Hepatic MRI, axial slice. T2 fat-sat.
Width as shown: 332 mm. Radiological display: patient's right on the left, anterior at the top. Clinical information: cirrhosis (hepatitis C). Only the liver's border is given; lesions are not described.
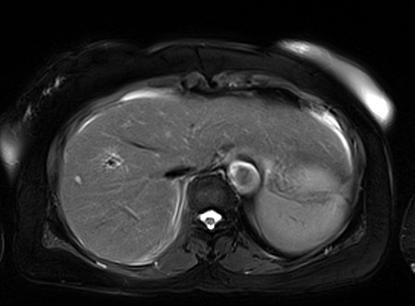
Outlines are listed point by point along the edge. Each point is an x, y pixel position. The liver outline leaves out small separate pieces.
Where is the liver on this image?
The outline of the liver runs through 222,97 235,97 239,100 252,101 254,103 271,104 273,106 292,109 308,117 314,118 332,135 334,135 340,144 346,158 347,177 344,181 342,174 337,169 323,161 308,161 306,163 300,163 287,157 268,155 247,146 236,146 230,143 225,143 215,152 215,155 206,164 198,169 195,170 192,166 173,166 162,171 162,175 171,178 174,184 171,209 158,235 141,253 128,259 113,259 111,257 104,256 89,247 77,234 62,207 62,179 64,177 65,153 71,141 92,120 134,101 163,100 203,104 215,98.